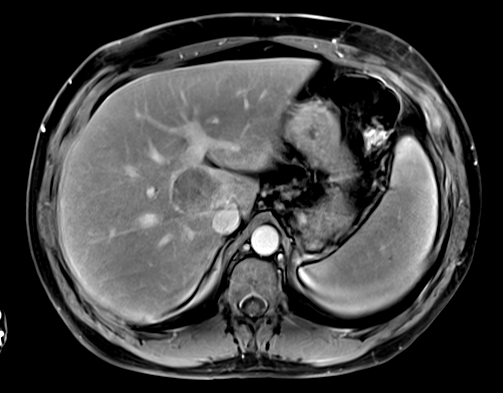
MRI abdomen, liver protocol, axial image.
T1 fat-sat after contrast, delayed phase.
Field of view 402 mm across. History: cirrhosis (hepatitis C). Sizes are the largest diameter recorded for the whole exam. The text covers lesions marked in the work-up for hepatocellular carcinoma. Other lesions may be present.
Description: Segment VII observation. It has nearly the same signal as the liver in the delayed phase. There is a 70 mm segment I observation. It shows washout in the delayed phase and has an enhancing capsule.
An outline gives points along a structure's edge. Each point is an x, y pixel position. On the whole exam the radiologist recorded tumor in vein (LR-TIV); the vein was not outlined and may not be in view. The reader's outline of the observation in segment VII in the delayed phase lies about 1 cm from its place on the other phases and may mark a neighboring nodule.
The outline of the observation in segment VII runs through (82, 267) (86, 269) (86, 279) (84, 283) (80, 278) (80, 269). Outline of the observation in segment I: (181, 166) (205, 166) (233, 178) (235, 184) (231, 198) (224, 204) (214, 207) (206, 214) (187, 213) (178, 209) (169, 199) (169, 184) (173, 174).